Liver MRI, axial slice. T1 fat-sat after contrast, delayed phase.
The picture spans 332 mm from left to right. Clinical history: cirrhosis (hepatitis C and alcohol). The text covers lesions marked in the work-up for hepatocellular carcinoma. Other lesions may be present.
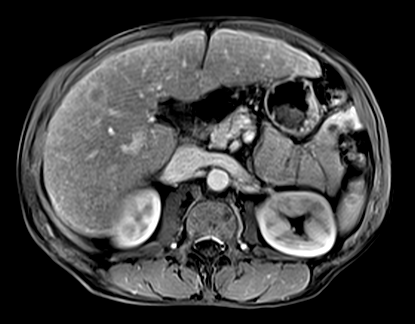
There is an observation of 22 mm in segment V. It washes out in the delayed phase and has an enhancing capsule.
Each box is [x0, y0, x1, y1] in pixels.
Position of the observation: [87, 86, 104, 108]. Reading of the full exam: LR-5, definitely HCC. Biopsy showed poorly differentiated hepatocellular carcinoma.